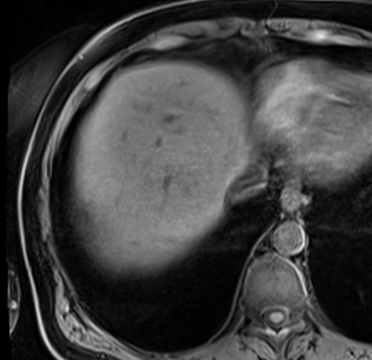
MRI abdomen, liver protocol with an extracellular gadolinium agent, four matched axial images.
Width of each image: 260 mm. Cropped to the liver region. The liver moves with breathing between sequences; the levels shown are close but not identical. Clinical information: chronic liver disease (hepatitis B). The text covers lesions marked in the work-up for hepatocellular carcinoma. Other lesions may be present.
1. Unenhanced T1 fat-sat.
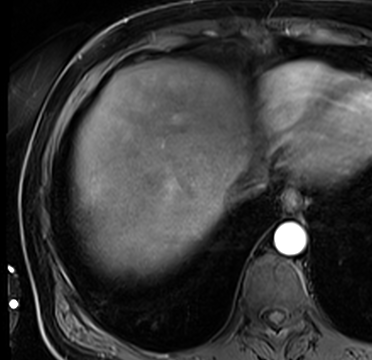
2. Arterial phase T1 with fat suppression.
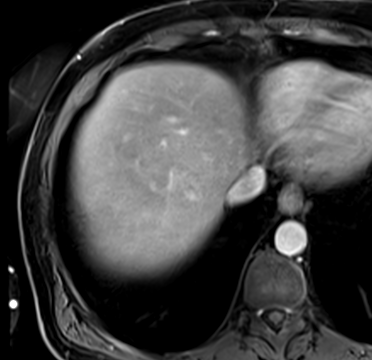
3. T1 fat-sat after contrast, portal venous phase.
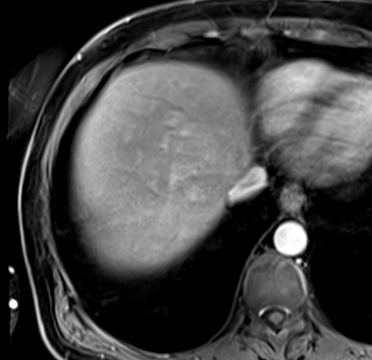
4. T1 fat-sat after contrast, delayed phase.
Summary: This patient had no HCC.